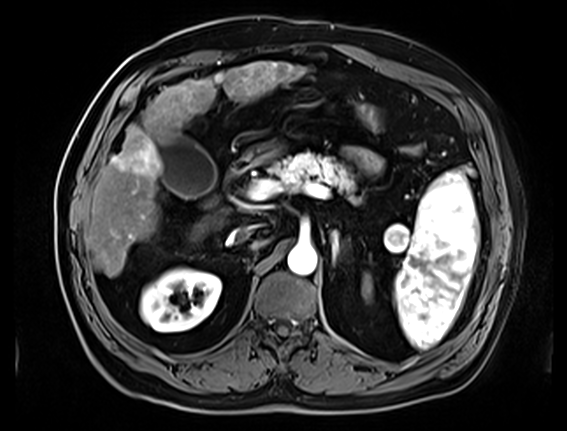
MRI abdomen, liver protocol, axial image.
Arterial phase T1 with fat suppression.
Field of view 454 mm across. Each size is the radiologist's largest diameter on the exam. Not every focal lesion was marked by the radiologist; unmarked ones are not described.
- Findings: This image shows a 48 mm segment 5 lesion. It enhances more than the liver in the arterial phase.
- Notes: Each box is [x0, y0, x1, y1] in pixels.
- Position: Bounding box of the lesion: [110, 140, 160, 176].
- Impression: With all sequences, the radiologist's category is LI-RADS category LR-5 (definitely HCC). Biopsy showed well differentiated hepatocellular carcinoma.